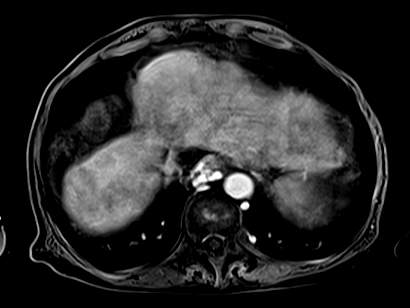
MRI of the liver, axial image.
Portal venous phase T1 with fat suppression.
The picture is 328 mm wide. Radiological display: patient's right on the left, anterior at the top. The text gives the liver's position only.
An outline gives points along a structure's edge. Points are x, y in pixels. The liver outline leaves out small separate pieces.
The liver's border passes through 185,50 199,50 219,62 233,65 246,72 263,86 276,90 296,90 298,92 315,95 324,102 328,119 331,123 335,136 344,147 343,161 339,165 327,169 315,169 313,171 288,171 265,163 249,163 222,150 206,150 196,146 176,146 172,144 166,147 160,156 159,179 154,192 142,208 123,226 116,227 114,229 101,230 99,232 94,232 79,226 63,204 63,178 66,172 82,164 105,145 119,139 127,138 134,134 136,131 137,90 143,70 152,62 165,55 183,52.